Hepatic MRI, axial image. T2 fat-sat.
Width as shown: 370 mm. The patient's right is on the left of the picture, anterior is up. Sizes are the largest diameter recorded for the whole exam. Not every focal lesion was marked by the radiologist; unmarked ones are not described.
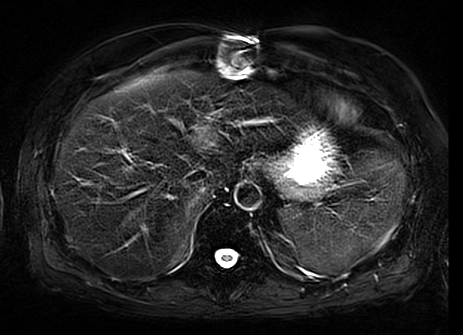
FINDINGS: There is an observation in segments 2 and 4. It is mildly hyperintense on T2.
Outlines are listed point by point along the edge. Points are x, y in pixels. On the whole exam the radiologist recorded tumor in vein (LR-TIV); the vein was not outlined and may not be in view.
The outline of the observation runs through (200, 121) (215, 124) (219, 126) (222, 131) (222, 145) (214, 155) (195, 153) (189, 147) (189, 130) (194, 124).
IMPRESSION: Tissue diagnosis: well differentiated HCC.